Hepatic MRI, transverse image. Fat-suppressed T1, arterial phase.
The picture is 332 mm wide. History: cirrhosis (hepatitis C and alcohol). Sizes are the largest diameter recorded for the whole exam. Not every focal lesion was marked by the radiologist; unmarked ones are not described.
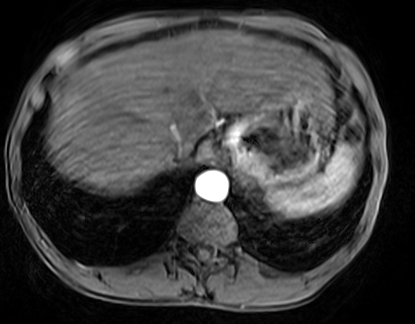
Findings: There is a 17 mm segment VIII lesion. It is hyperintense in the arterial phase. This slice passes off its center.
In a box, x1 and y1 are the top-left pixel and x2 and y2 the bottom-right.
Bounding box of the lesion: x1=92 y1=63 x2=100 y2=73.